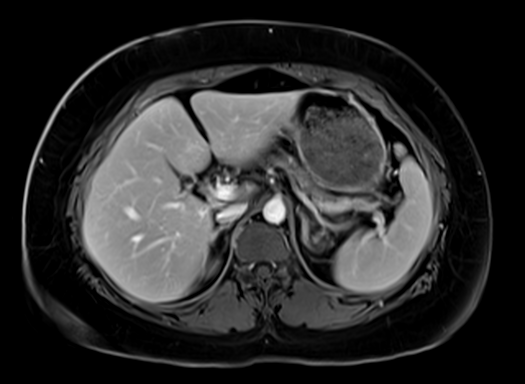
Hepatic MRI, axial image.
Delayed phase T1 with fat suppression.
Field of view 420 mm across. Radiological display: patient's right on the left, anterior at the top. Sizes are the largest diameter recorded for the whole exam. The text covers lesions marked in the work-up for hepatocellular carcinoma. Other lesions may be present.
This image shows a 14 mm lesion in segment 5. It stays brighter than the liver in the delayed phase (no washout) and shows no capsule. With all sequences, the radiologist's category is LI-RADS category LR-2 (probably benign). Recorded as a hemangioma.